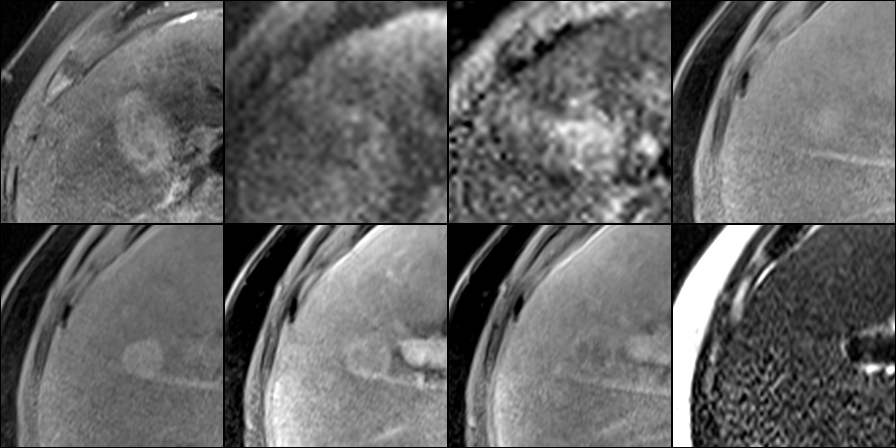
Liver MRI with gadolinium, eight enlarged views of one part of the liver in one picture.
Tiles from left to right. Upper row: fat-suppressed T2; high-b DWI; ADC map; pre-contrast T1. Lower row: arterial phase; portal venous phase; delayed phase; T2 HASTE.
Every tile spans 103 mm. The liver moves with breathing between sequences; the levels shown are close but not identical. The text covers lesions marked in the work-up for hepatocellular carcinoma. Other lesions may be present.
This image shows a segment 8 observation. It is about isointense to the liver on pre-contrast T1. It is hyperenhancing in the arterial phase. It has nearly the same signal as the liver in the portal venous phase. It washes out in the delayed phase. It has no correlate on high b-value diffusion. An enhancing capsule was recorded for this lesion.
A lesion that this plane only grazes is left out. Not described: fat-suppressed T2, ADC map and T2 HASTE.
Major features: arterial phase hyperenhancement, washout and an enhancing capsule. LI-RADS LR-5. HCC by imaging criteria.